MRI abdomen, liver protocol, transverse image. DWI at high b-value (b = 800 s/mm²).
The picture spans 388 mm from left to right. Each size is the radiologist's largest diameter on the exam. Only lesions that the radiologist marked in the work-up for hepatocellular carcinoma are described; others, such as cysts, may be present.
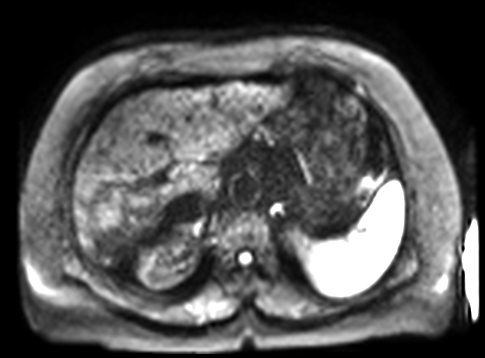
A 3.0 cm segment V observation is seen. It is brighter than the liver on high b-value diffusion.
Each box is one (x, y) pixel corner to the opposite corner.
Bounding box of the observation: (97, 207) to (121, 232). With all sequences, the radiologist's category is LI-RADS LR-5. Tissue diagnosis: well differentiated HCC.